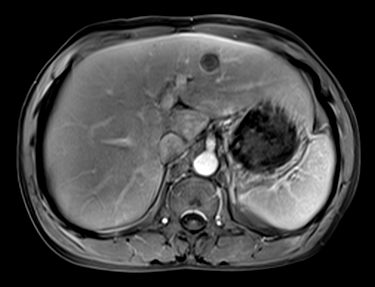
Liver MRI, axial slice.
Fat-suppressed T1, delayed phase.
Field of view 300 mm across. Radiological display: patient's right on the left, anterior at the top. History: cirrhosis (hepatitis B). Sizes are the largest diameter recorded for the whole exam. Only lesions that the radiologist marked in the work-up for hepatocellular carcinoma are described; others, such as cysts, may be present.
Description: 18 mm nodule in segment 2. It is darker than the liver in the delayed phase (washout). The radiologist also recorded an enhancing capsule in the delayed phase.
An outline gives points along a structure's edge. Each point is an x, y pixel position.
The outline of the nodule runs through 203,53 215,53 217,55 218,65 214,71 205,71 200,66 199,57.
Conclusion: Reading of the full exam: LR-5 (definitely HCC). Diagnosed as hepatocellular carcinoma on imaging.